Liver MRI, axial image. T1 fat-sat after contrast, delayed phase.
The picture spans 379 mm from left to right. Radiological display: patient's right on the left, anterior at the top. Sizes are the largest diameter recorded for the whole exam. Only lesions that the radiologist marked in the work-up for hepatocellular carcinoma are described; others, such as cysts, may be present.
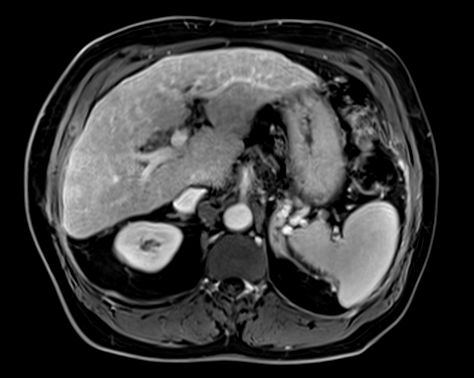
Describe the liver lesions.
A lesion of 6.3 cm in segments 5, 6, 7 and 8 is seen. It shows no washout in the delayed phase and has no enhancing capsule. It is cut away from its widest part here.
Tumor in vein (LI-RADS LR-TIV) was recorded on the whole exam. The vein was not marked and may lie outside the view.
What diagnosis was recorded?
Tissue diagnosis: HCC.